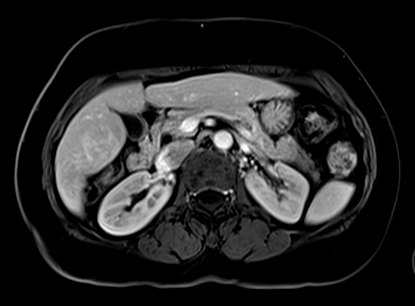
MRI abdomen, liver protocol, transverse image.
Fat-suppressed T1, portal venous phase.
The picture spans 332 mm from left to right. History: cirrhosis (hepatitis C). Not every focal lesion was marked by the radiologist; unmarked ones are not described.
- Findings: A lesion of 47 mm in segment V is seen. It has nearly the same signal as the liver in the portal venous phase and has an enhancing capsule. It is cut away from its widest part here. Washout in the portal venous phase was recorded for this lesion and is subtle at most on this image.
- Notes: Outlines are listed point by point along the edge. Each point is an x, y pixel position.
- Position: Outline of the lesion: (101, 127) (107, 127) (107, 129) (117, 140) (117, 145) (111, 154) (103, 157) (90, 157) (84, 151) (83, 137) (87, 133).
- Impression: Reading of the full exam: LI-RADS LR-5. Tissue diagnosis: well differentiated HCC.